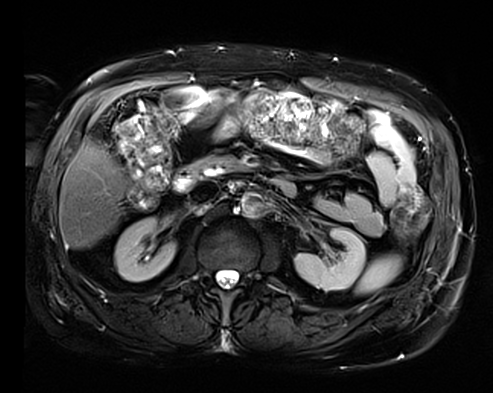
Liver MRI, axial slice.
T2 fat-sat.
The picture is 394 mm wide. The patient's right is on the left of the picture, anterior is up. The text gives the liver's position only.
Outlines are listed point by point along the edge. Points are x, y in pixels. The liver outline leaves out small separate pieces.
Liver outline: (91, 147) (96, 147) (102, 150) (107, 157) (110, 158) (122, 179) (125, 187) (125, 195) (122, 198) (117, 198) (115, 200) (120, 207) (108, 230) (99, 239) (89, 244) (76, 247) (65, 236) (62, 217) (60, 214) (60, 199) (71, 167) (73, 167) (77, 160).